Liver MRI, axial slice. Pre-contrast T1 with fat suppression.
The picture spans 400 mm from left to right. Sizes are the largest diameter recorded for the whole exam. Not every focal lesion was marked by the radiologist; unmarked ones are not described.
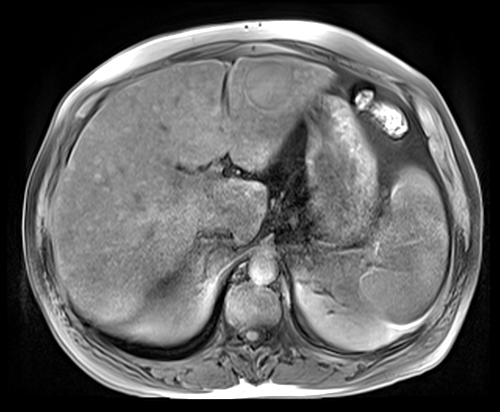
- Findings: 42 mm segment 3 lesion. It is about isointense to the liver on pre-contrast T1.
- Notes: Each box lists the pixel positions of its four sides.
- Position: The lesion lies within left=246, top=63, right=292, bottom=107.
- Impression: Reading of the full exam: LR-5 (definitely HCC). HCC by imaging criteria.